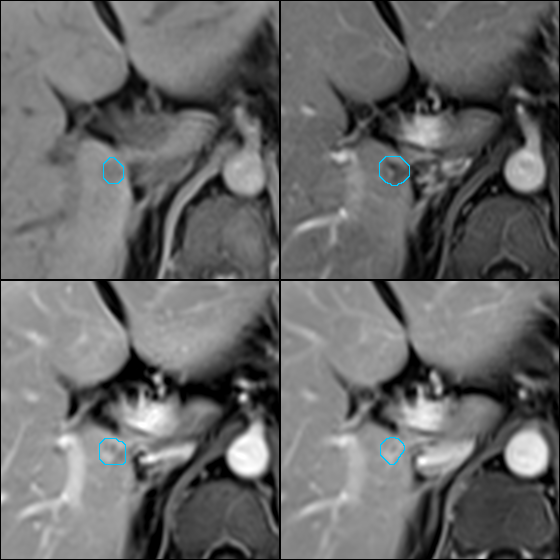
Liver MRI with extracellular contrast, four enlarged views of one part of the liver in one picture.
Tiles from left to right. Upper row: pre-contrast T1; arterial phase. Lower row: portal venous phase; delayed phase.
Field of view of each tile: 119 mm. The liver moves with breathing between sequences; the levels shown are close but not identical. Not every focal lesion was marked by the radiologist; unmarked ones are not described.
There is a 14 mm segment 5 lesion. It is darker than the liver on pre-contrast T1. It is darker than the liver in the arterial phase. It has nearly the same signal as the liver in the portal venous phase. It does not wash out in the delayed phase and shows no capsule.
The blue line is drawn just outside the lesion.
LI-RADS category LR-2 (probably benign). Recorded as a hemangioma.